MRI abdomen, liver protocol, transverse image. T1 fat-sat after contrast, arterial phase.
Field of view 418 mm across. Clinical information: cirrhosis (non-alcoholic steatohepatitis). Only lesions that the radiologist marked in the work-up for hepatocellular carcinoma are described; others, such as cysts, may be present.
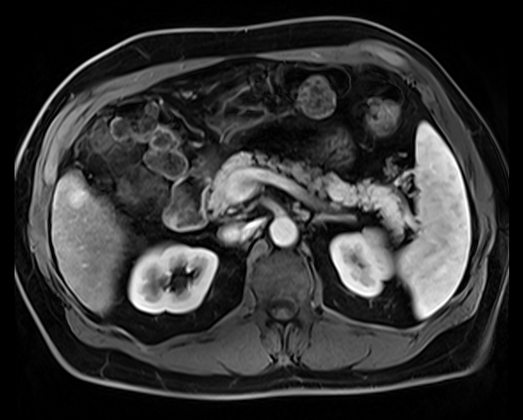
Findings: 1.8 cm observation in segment V. It enhances more than the liver in the arterial phase.
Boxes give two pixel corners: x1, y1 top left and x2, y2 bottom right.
Bounding box of the observation: x1=67 y1=187 x2=86 y2=209.